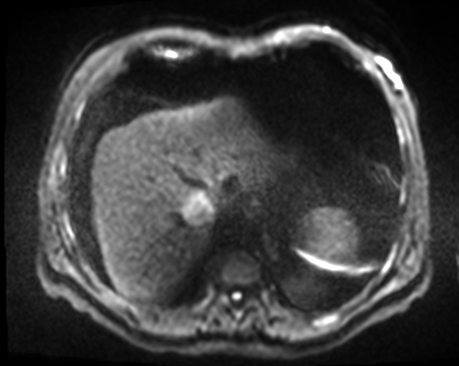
MRI abdomen, liver protocol, axial slice.
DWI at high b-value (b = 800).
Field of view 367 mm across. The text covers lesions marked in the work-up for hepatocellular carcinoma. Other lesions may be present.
28 mm segment 8 observation. It has high signal on high b-value diffusion.
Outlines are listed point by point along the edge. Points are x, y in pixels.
The outline of the observation runs through 194,193 202,193 211,202 214,210 214,222 203,222 200,224 191,224 187,222 183,209 187,205 189,198.